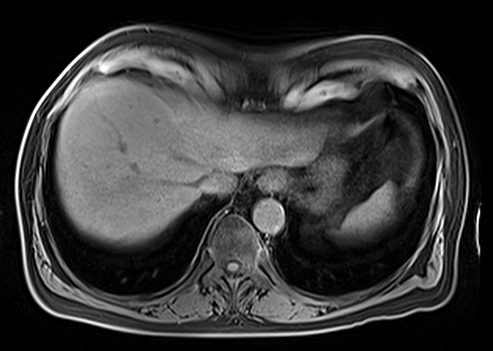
MRI of the liver, axial image.
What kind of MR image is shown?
Pre-contrast T1 with fat suppression.
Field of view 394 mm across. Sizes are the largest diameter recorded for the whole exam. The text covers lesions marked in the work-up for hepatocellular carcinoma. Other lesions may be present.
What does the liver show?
There is a lesion of 30 mm in segment VII. It has low signal on pre-contrast T1.
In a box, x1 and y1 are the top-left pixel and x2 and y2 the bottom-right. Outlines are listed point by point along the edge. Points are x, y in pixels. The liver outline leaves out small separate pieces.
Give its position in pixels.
Bounding box of the lesion: x1=116 y1=180 x2=148 y2=204.
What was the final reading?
With all sequences, the radiologist's category is LR-5, definitely HCC. Tissue diagnosis: poorly differentiated HCC.
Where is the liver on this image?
Liver outline: 98,80 144,80 146,82 152,82 155,85 159,85 162,88 171,91 188,102 193,102 212,113 216,113 224,118 233,119 235,121 249,122 257,119 280,118 282,116 318,116 327,128 329,135 326,141 326,146 321,153 307,162 298,162 293,165 259,165 257,167 245,168 242,171 237,187 232,192 204,193 199,195 181,211 165,231 143,246 113,245 111,243 105,243 101,240 95,239 72,219 66,209 64,200 60,193 60,188 58,187 58,121 69,102 77,94.